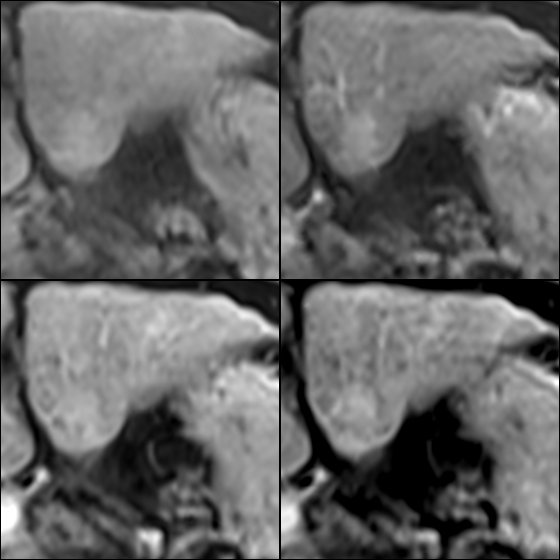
Hepatic MRI with gadolinium, four enlarged views of one part of the liver in one picture.
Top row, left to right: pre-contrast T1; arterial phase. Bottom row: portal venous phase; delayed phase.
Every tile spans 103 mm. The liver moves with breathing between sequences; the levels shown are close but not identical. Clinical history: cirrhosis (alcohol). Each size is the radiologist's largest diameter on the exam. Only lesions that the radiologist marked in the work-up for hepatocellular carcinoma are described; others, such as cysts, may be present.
Description: There is a 2.5 cm observation in segment 3. It is hyperintense on pre-contrast T1. It is hyperintense in the arterial phase. It is brighter than the liver in the portal venous phase. It is brighter than the liver in the delayed phase. The radiologist also recorded an enhancing capsule. Washout was recorded for this lesion but is not obvious on these views.
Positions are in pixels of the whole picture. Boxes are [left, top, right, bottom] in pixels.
Position of the observation on the arterial phase tile: [344, 112, 396, 160]. On the pre-contrast T1 tile, the observation lies within [62, 115, 102, 163].
Impression: Observation of 2.5 cm in segment 3. Major features: arterial phase hyperenhancement, washout and an enhancing capsule. Further features on the exam: fat in the lesion. LI-RADS LR-5. HCC by imaging criteria.